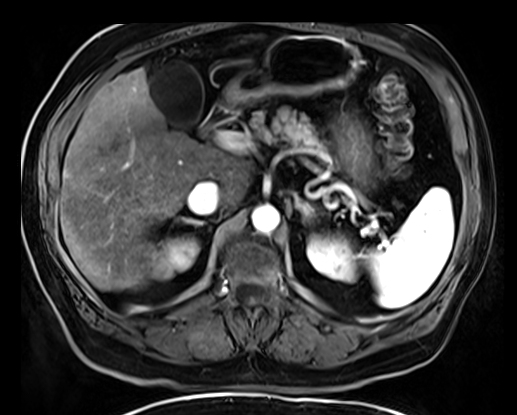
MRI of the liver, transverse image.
T1 fat-sat after contrast, arterial phase.
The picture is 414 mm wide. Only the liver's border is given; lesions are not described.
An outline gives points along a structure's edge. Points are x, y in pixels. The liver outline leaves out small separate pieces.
The liver's border passes through 140,70 148,99 161,118 166,134 179,134 196,146 247,165 251,177 244,193 230,204 223,198 221,179 219,177 206,176 199,178 188,189 181,203 169,215 157,219 152,225 148,236 149,249 141,276 136,281 123,287 102,286 84,271 68,242 63,221 64,179 78,135 97,98 102,92 115,83.